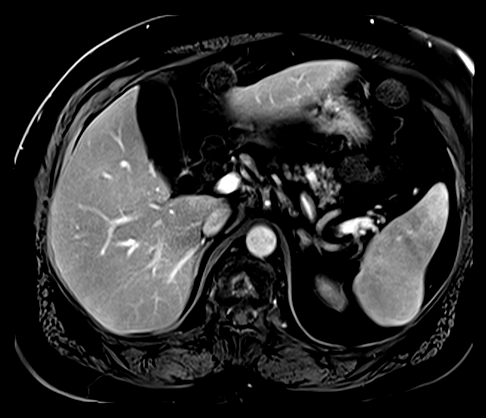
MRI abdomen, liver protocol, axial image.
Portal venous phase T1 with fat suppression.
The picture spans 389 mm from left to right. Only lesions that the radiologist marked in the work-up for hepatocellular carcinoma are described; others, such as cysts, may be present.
Impression: No hepatocellular carcinoma was diagnosed in this patient. Chronic liver disease without cirrhosis.
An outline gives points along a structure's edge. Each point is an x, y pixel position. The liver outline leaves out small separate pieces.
The liver's border passes through 133,92 134,97 131,106 135,133 150,172 168,189 168,194 165,200 168,202 174,202 181,199 204,199 216,200 224,202 225,204 215,208 207,214 200,224 197,234 196,252 190,267 183,298 177,311 166,321 159,322 149,327 120,328 93,315 90,310 87,309 84,301 65,276 53,246 53,211 63,174 80,142 102,114 125,96. A separate part of the liver in this plane: 325,62 331,64 354,65 346,70 330,86 315,92 296,103 277,107 263,113 247,114 240,110 231,99 231,95 236,90 249,89 264,81 270,80 291,68 311,64 322,64.